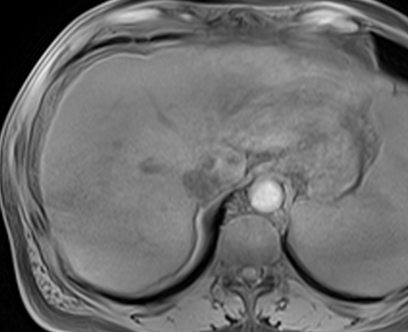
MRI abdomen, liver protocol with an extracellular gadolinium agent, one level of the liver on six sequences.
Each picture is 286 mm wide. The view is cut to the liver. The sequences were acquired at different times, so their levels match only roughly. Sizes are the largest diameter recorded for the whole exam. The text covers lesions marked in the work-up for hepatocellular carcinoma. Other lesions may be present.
Image 1 of 6: Pre-contrast T1 with fat suppression. The 18 mm observation in segment VII cannot be told from the liver on pre-contrast T1.
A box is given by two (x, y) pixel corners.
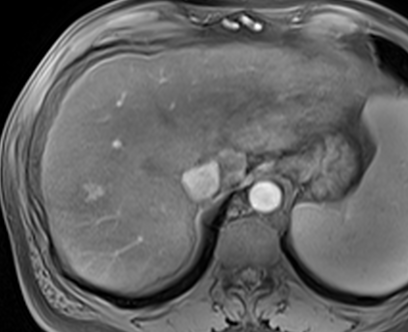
Image 2 of 6: Arterial phase T1 with fat suppression. The observation is hyperenhancing in the arterial phase. Bounding box of the observation: (81, 183)-(103, 201).
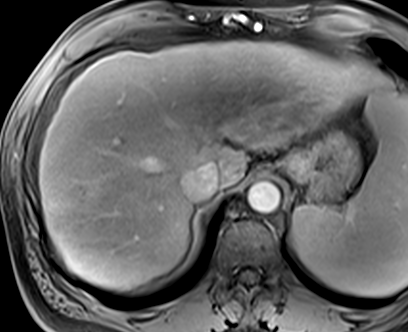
Image 3 of 6: Portal venous phase T1 with fat suppression. The observation is about isointense to the liver in the portal venous phase. Bounding box of the observation: (78, 181)-(100, 198).
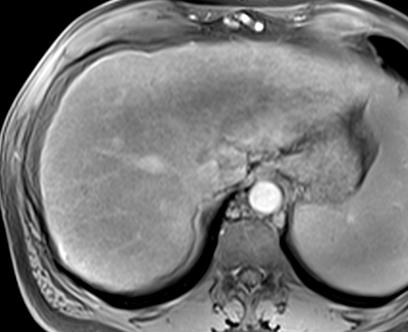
Image 4 of 6: Fat-suppressed T1, delayed phase. The observation shows subtle washout in the delayed phase. Position of the observation: (78, 182)-(99, 200).
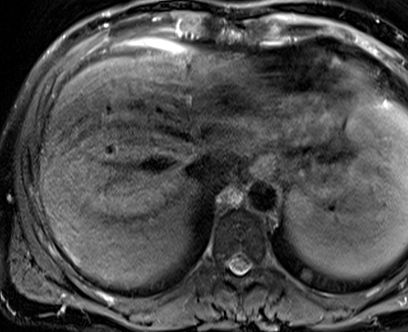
Image 5 of 6: Fat-suppressed T2. The observation is not visible on T2.
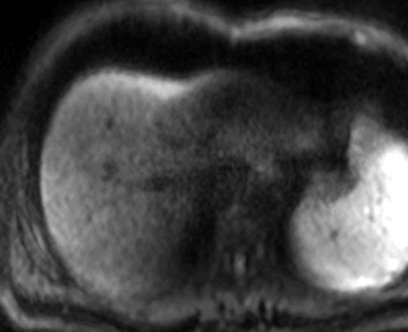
Image 6 of 6: DWI at high b-value, b600. The observation has no correlate on high b-value diffusion.
Findings: The radiologist also recorded an enhancing capsule.
Impression: 18 mm segment VII observation. Major features: arterial phase hyperenhancement, washout and an enhancing capsule. LI-RADS LR-5. HCC by imaging criteria.